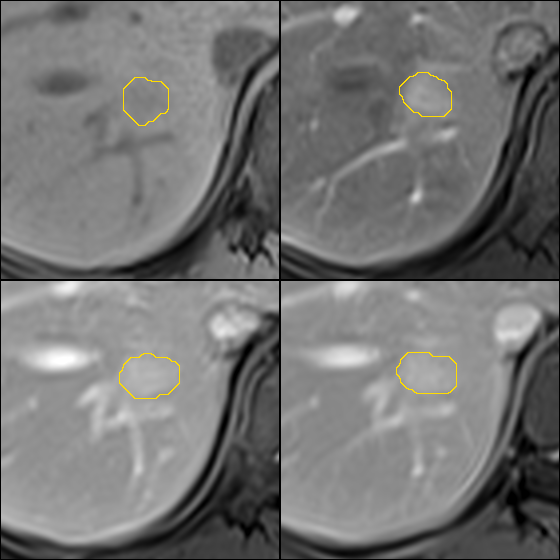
MRI of the liver with gadolinium, four enlarged views of one part of the liver in one picture.
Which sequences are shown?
Tiles from left to right. Upper row: pre-contrast T1; arterial phase. Lower row: portal venous phase; delayed phase.
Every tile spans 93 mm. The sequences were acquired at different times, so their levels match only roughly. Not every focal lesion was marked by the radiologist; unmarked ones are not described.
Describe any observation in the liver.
This image shows a 21 mm lesion in segment VII. It is hypointense on pre-contrast T1. It shows arterial phase hyperenhancement. It is brighter than the liver in the portal venous phase and shows no capsule. It is brighter than the liver in the delayed phase. Washout was recorded for this lesion but is not obvious on these views.
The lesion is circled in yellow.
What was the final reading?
21 mm segment VII lesion. LI-RADS LR-5. Biopsy showed well differentiated hepatocellular carcinoma.